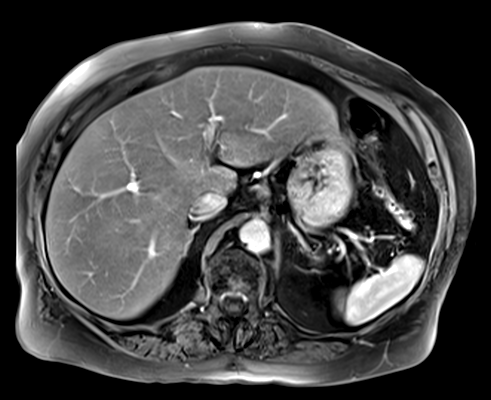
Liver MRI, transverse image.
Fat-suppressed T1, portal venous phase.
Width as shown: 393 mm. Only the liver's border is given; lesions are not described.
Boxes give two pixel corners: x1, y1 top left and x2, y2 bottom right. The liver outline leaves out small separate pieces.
The liver lies within x1=46 y1=69 x2=331 y2=319.